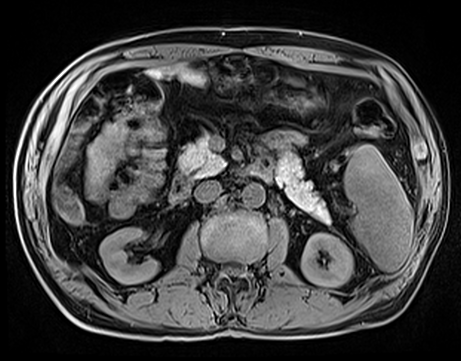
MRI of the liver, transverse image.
Pre-contrast T1 with fat suppression.
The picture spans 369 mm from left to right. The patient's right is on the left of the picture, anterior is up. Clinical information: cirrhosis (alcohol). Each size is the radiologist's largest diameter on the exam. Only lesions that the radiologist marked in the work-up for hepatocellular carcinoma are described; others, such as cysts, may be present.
{"findings": "This image shows a 23 mm lesion in segment 6. It is hypointense on pre-contrast T1.",
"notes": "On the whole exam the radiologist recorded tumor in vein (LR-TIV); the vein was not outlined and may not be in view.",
"impression": "Recorded diagnosis: HCC."}